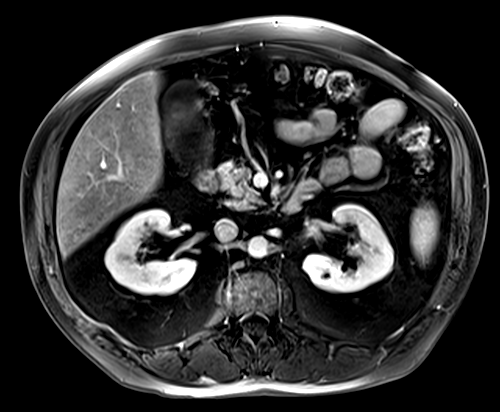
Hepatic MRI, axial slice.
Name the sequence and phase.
Fat-suppressed T1, portal venous phase.
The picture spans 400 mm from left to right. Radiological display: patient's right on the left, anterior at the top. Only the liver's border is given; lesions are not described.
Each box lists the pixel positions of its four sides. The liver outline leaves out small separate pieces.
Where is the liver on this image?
The liver lies within left=55, top=71, right=164, bottom=254.